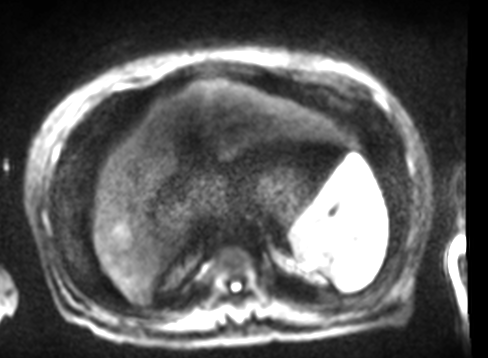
MRI abdomen, liver protocol, transverse image.
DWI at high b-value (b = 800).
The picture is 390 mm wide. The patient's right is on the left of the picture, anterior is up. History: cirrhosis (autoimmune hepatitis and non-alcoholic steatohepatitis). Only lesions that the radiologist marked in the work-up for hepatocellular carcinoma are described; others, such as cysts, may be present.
Observation of 15 mm in segment 6. It is hyperintense on high b-value diffusion.
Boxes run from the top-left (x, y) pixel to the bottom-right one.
Position of the observation: (113, 224) to (131, 246). With all sequences, the radiologist's category is LI-RADS category LR-5 (definitely HCC). HCC by imaging criteria.